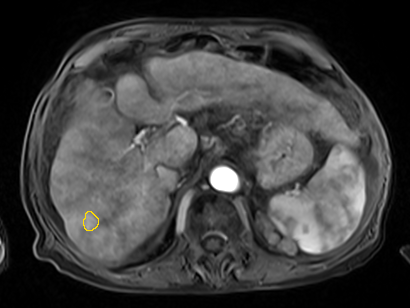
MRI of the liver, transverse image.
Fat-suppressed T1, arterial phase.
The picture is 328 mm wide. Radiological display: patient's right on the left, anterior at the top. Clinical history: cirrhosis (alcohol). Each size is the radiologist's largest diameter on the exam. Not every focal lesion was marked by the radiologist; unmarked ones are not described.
- Findings: A 13 mm segment 7 observation is seen. It shows arterial phase hyperenhancement.
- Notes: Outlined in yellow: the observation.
- Impression: On the whole exam it was read as LR-5, definitely HCC. Biopsy: moderately differentiated hepatocellular carcinoma.